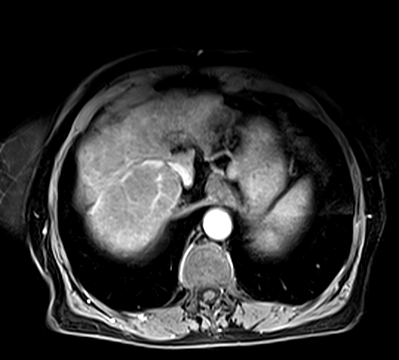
MRI abdomen, liver protocol, axial slice.
T1 fat-sat after contrast, delayed phase.
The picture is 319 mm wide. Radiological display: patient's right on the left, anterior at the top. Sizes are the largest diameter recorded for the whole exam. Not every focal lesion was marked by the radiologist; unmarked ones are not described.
Summary: No hepatocellular carcinoma was diagnosed in this patient. The liver is cirrhotic.